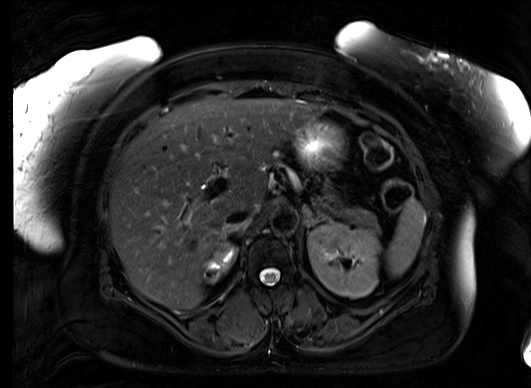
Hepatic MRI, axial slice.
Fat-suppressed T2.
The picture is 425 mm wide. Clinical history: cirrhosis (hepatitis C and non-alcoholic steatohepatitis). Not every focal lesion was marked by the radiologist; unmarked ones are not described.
Findings: This image shows a 30 mm lesion in segment 7. It is about isointense to the liver on T2.
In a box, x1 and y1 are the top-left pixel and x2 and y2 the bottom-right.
Position of the lesion: x1=186 y1=228 x2=214 y2=255.
Summary: Reading of the full exam: LI-RADS LR-5. Biopsy showed well differentiated hepatocellular carcinoma.